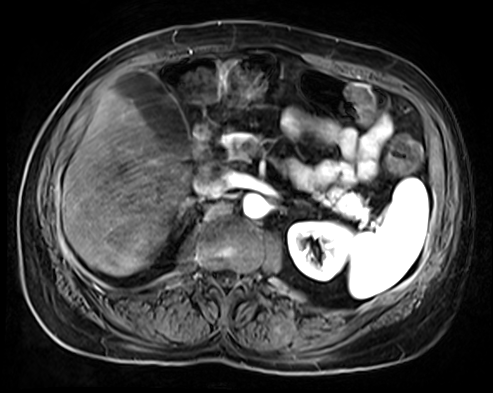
MRI abdomen, liver protocol, transverse image.
Fat-suppressed T1, arterial phase.
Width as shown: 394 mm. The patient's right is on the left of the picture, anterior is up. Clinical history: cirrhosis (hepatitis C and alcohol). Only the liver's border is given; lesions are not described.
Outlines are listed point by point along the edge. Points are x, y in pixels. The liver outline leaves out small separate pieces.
The outline of the liver runs through 110,93 115,93 121,99 129,103 133,112 136,114 154,140 158,149 166,158 176,164 189,167 187,177 189,188 184,190 178,196 173,214 168,223 154,231 151,239 152,251 147,260 136,269 128,272 110,270 82,254 72,240 66,225 66,188 69,172 91,135 99,113 108,94.